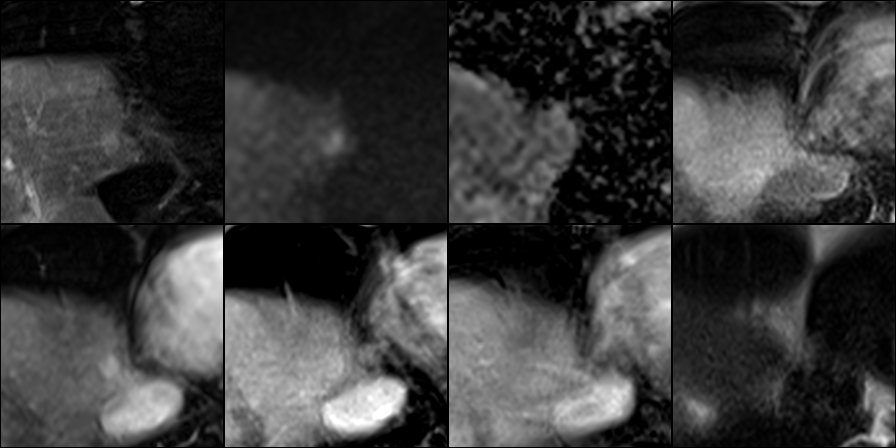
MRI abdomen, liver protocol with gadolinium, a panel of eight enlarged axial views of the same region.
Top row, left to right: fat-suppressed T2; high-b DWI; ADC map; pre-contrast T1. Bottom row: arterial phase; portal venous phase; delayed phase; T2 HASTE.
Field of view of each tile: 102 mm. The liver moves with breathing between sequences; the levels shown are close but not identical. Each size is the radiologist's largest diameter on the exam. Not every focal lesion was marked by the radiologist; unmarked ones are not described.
- Findings: This image shows a 1.2 cm segment IV observation. It is brighter than the liver on T2. It is brighter than the liver on high b-value diffusion. It is hyperenhancing in the arterial phase. It has no correlate on the ADC map, on pre-contrast T1, in the portal venous phase or in the delayed phase.
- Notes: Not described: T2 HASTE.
- Impression: 1.2 cm observation in segment IV. LI-RADS category LR-4 (probably HCC). The major features alone give LR-3; ancillary features allow a step up to LR-4. The radiologist's working diagnosis was a dysplastic nodule.